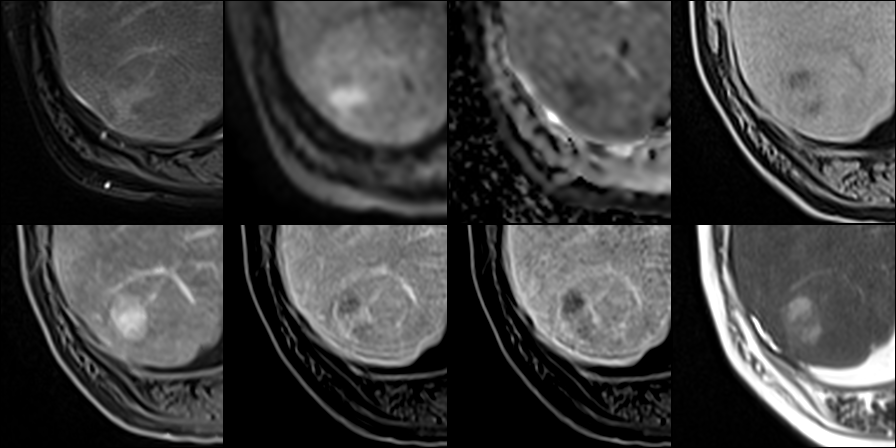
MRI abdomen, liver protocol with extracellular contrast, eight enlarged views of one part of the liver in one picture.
Tiles from left to right. Upper row: fat-suppressed T2; high-b DWI; ADC map; pre-contrast T1. Lower row: arterial phase; portal venous phase; delayed phase; T2 HASTE.
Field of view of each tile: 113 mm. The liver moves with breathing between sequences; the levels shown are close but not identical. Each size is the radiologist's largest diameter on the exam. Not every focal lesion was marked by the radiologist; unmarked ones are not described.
- Findings: There is a 30 mm observation in segment 7. It is mildly hyperintense on T2. It is dark on the ADC map. It is hyperenhancing in the arterial phase. It shows washout in the portal venous phase. It shows washout in the delayed phase. An enhancing capsule was recorded for this lesion.
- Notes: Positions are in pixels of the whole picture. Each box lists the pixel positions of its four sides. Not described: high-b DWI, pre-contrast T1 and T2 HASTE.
- Position: On the arterial phase tile, the observation lies within left=111, top=293, right=146, bottom=341.
- Impression: 30 mm observation in segment 7. Major features: arterial phase hyperenhancement, washout and an enhancing capsule. Further features on the exam: fat in the lesion. LI-RADS LR-5. Diagnosed as hepatocellular carcinoma on imaging.